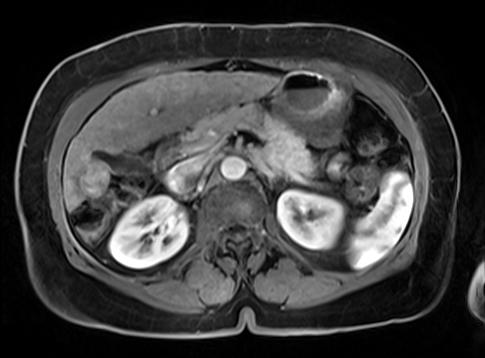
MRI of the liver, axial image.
Fat-suppressed T1, arterial phase.
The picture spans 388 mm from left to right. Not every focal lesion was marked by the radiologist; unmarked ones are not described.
FINDINGS: There is a lesion of 30 mm in segment 5. It is brighter than the liver in the arterial phase.